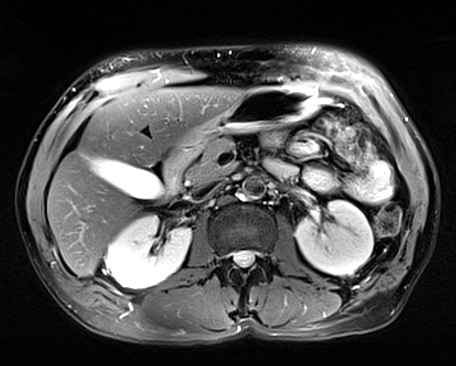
MRI of the liver, axial image.
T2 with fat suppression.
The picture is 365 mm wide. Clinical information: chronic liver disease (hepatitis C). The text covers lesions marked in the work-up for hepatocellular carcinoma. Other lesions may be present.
Summary: This patient had no HCC.
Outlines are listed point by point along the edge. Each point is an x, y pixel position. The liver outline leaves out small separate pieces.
The outline of the liver runs through (215, 87) (238, 89) (240, 92) (227, 106) (203, 118) (172, 138) (153, 162) (149, 164) (140, 164) (134, 161) (117, 158) (115, 156) (99, 155) (97, 153) (90, 155) (87, 158) (87, 168) (111, 188) (133, 200) (139, 208) (139, 214) (110, 240) (107, 246) (96, 258) (95, 266) (90, 274) (79, 275) (73, 271) (62, 256) (59, 241) (50, 222) (49, 201) (62, 164) (73, 151) (82, 147) (81, 145) (85, 132) (94, 114) (112, 100) (132, 93) (151, 92) (153, 90) (160, 89) (213, 89).